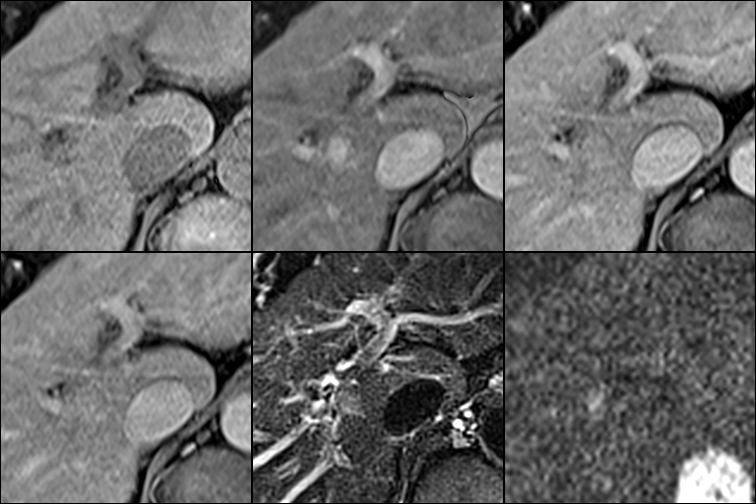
Liver MRI with extracellular contrast, a panel of six enlarged axial views of the same region.
Top row, left to right: pre-contrast T1; arterial phase; portal venous phase. Bottom row: delayed phase; fat-suppressed T2; high-b DWI.
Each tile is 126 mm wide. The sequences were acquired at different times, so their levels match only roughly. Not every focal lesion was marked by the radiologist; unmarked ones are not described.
{"findings": "A 21 mm segment 6 nodule is seen. It enhances more than the liver in the arterial phase. It has nearly the same signal as the liver in the portal venous phase. It has nearly the same signal as the liver in the delayed phase and is bordered by an enhancing capsule. It is slightly brighter than the liver on T2. It cannot be told from the liver on pre-contrast T1. The radiologist also recorded washout, which is at most subtle on these views.",
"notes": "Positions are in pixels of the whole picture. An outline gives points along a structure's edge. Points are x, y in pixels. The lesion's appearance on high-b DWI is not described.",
"position": "On the arterial phase tile, the outline of the nodule runs through (340, 127) (350, 127) (360, 136) (361, 152) (353, 166) (339, 165) (330, 156) (331, 136). Outline of the nodule on the portal venous phase tile: (597, 128) (603, 128) (614, 138) (616, 158) (611, 164) (588, 165) (579, 153) (580, 138).", "impression": "21 mm nodule in segment 6. Major features: arterial phase hyperenhancement, washout and an enhancing capsule. LI-RADS category LR-5 (definitely HCC). Tissue diagnosis: well differentiated HCC."}